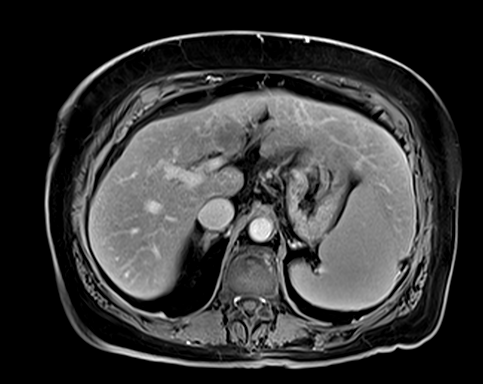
MRI of the liver, axial slice.
Delayed phase T1 with fat suppression.
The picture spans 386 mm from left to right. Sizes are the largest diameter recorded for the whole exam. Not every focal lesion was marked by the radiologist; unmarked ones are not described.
FINDINGS: There is a 44 mm observation in segment IV. It washes out in the delayed phase. This slice passes off its center. The radiologist also recorded an enhancing capsule in the delayed phase.
Impression: With all sequences, the radiologist's category is LI-RADS category LR-5 (definitely HCC). HCC by imaging criteria.